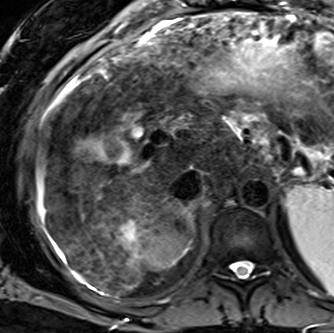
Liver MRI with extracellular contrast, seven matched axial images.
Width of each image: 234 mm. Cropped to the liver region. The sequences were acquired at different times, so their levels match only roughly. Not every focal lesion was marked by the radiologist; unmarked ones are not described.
Image 1: T2 with fat suppression.
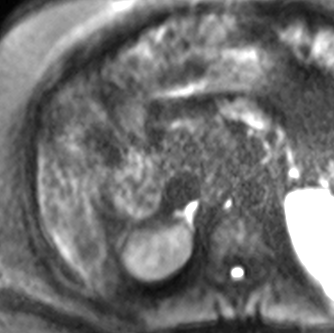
Image 2: DWI at high b-value (b = 800).
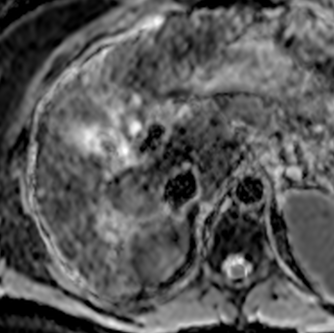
Image 3: ADC map.
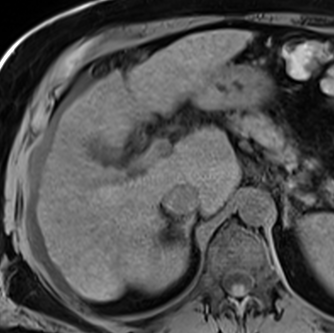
Image 4: Pre-contrast T1 with fat suppression.
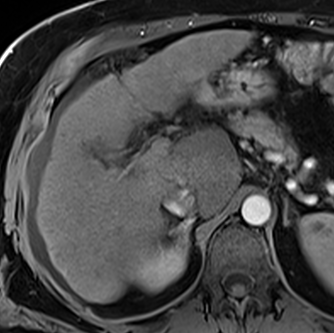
Image 5: Fat-suppressed T1, arterial phase.
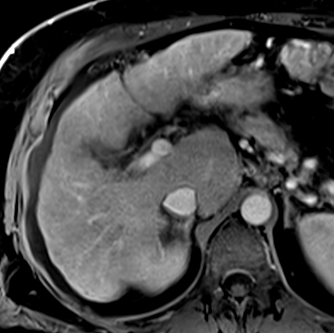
Image 6: T1 fat-sat after contrast, portal venous phase.
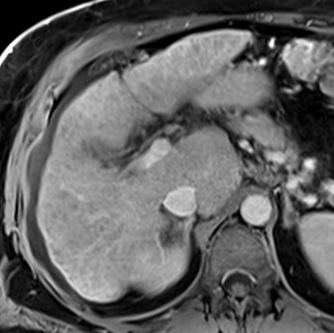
Image 7: Delayed phase T1 with fat suppression.
This patient had no HCC. The liver is cirrhotic.